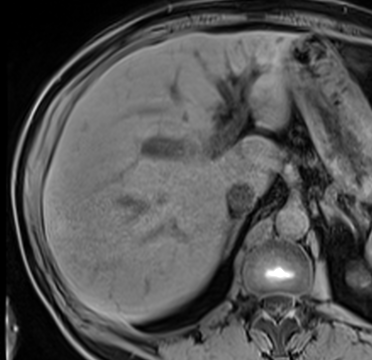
Hepatic MRI with gadolinium, six axial images at one level of the liver.
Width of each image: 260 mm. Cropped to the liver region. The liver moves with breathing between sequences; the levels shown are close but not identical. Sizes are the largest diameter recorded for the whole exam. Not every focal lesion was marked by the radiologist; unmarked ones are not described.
(1/6) Pre-contrast T1 with fat suppression.
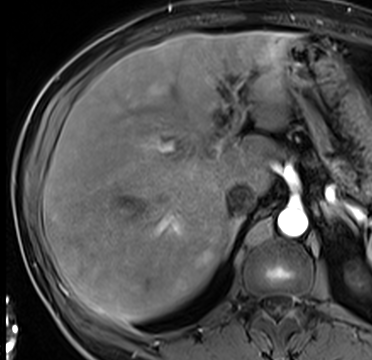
(2/6) Fat-suppressed T1, arterial phase.
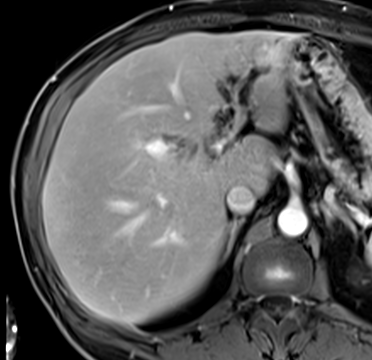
(3/6) Fat-suppressed T1, portal venous phase.
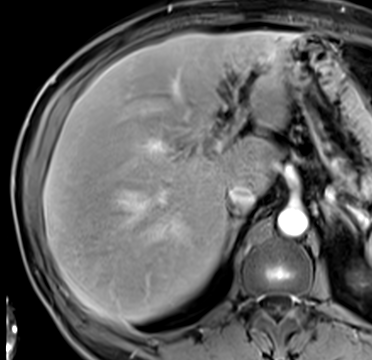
(4/6) Fat-suppressed T1, delayed phase.
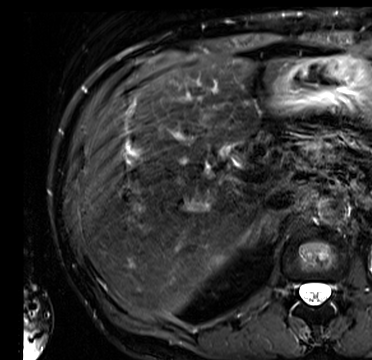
(5/6) T2 fat-sat.
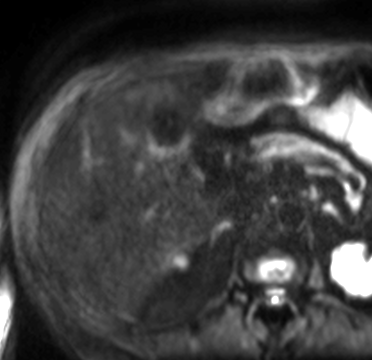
(6/6) DWI at high b-value, b600.
{"impression": "No hepatocellular carcinoma was diagnosed in this patient. Chronic liver disease without cirrhosis."}